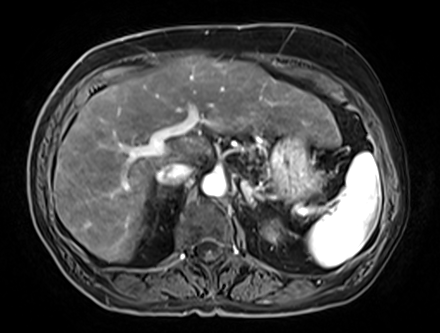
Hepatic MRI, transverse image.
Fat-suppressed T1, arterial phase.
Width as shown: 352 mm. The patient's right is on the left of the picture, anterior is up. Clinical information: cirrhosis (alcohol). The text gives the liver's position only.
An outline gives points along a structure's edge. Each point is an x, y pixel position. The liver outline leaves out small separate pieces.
Liver outline: (194, 60) (205, 60) (230, 65) (246, 65) (262, 72) (267, 79) (274, 82) (284, 90) (316, 99) (328, 111) (339, 140) (335, 142) (326, 142) (305, 133) (302, 130) (277, 123) (259, 123) (248, 125) (240, 129) (210, 130) (204, 128) (201, 134) (205, 140) (203, 148) (196, 156) (177, 157) (171, 159) (164, 163) (148, 182) (146, 206) (139, 225) (135, 229) (130, 240) (127, 255) (122, 259) (106, 257) (90, 248) (69, 227) (58, 207) (58, 178) (61, 155) (69, 135) (78, 122) (81, 114) (101, 94) (136, 79) (148, 76) (168, 66).